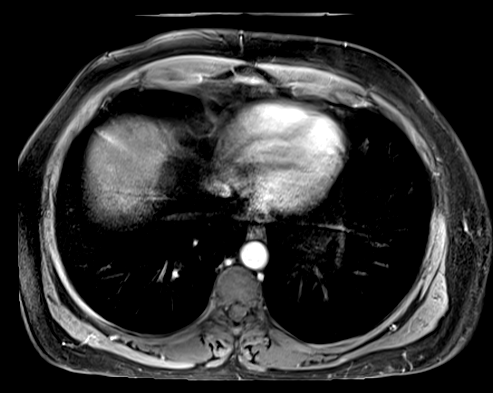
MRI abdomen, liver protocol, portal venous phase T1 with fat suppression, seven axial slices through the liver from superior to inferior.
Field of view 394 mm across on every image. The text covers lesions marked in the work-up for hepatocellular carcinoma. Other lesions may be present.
Image 1
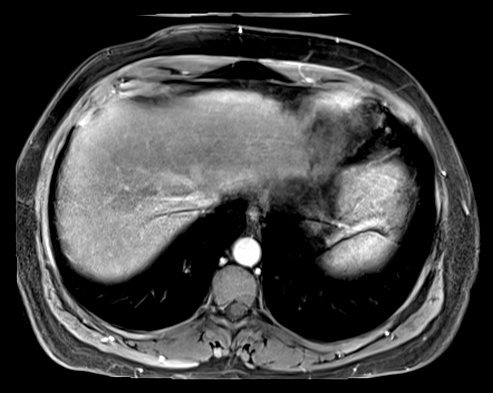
Image 2
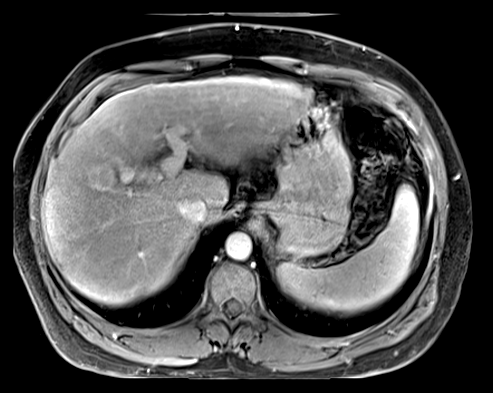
Image 3: A nodule in segment 8 has nearly the same signal as the liver in the portal venous phase.
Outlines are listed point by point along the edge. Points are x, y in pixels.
The outline of the nodule in segment 8 runs through 102,167 106,167 113,172 112,188 114,191 108,192 95,190 88,188 83,184 89,172.
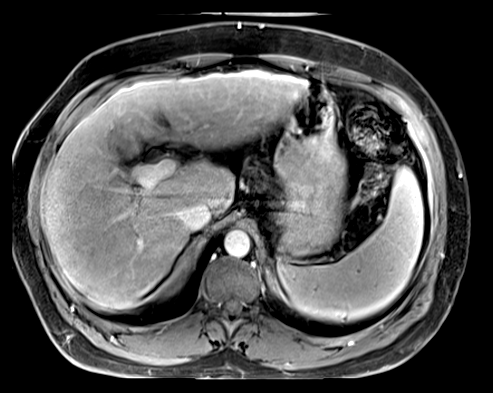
Image 4: The nodule in segment 8 is seen again. Outline of the nodule in segment 8: 91,167 105,171 106,181 109,187 106,193 104,190 94,192 86,186 86,173.
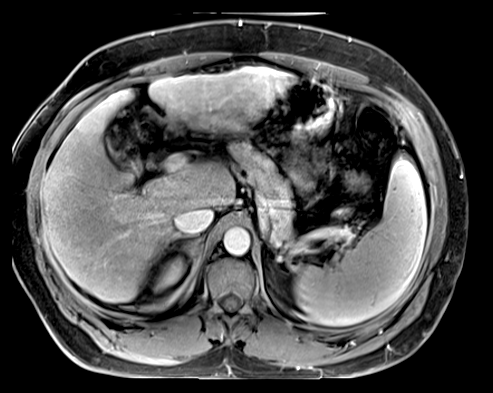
Image 5
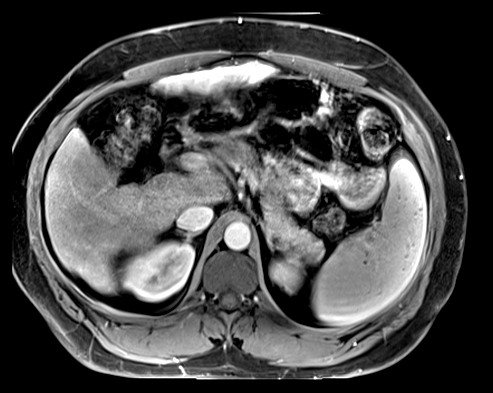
Image 6
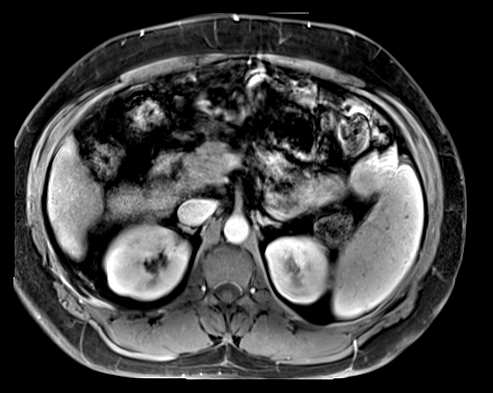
Image 7
FINDINGS: The 1.1 cm segment 6 nodule is not visible in the portal venous phase. The nodule in segment 5 cannot be told from the liver in the portal venous phase.
Summary: Three lesions marked on this exam: 1.1 cm nodule in segment 6, LR-3, presumed dysplastic nodule; nodule in segment 8, LR-5, HCC by imaging; nodule in segment 5, LR-3, presumed dysplastic nodule. Single tumor, early stage by the Barcelona criteria. The liver is cirrhotic. The radiologist recorded moderate cirrhotic distortion.